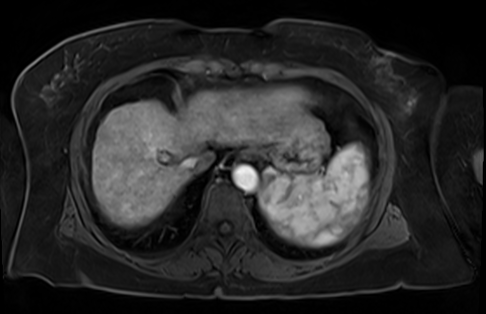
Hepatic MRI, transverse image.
Fat-suppressed T1, arterial phase.
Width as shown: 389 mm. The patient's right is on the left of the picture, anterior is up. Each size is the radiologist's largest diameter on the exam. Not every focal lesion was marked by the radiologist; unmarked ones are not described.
Reading: A 1.1 cm nodule in segment VIII is seen. It shows arterial phase hyperenhancement. This slice passes off its center.
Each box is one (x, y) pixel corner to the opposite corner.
Bounding box of the nodule: (123, 204) to (131, 209). A second reader placed it within (123, 204) to (131, 209).
Impression: Reading of the full exam: LI-RADS LR-3. The radiologist's working diagnosis was a dysplastic nodule.